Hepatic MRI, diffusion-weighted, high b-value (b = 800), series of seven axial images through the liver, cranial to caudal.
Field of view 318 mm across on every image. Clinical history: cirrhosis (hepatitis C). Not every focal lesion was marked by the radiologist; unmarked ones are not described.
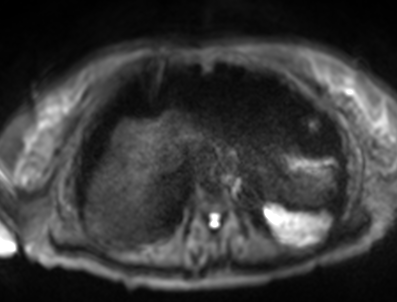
(1/7)
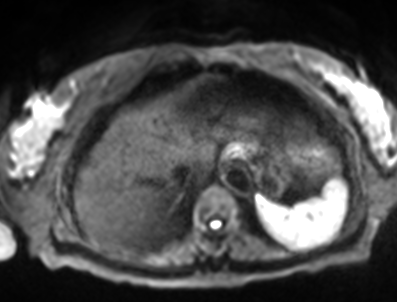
(2/7)
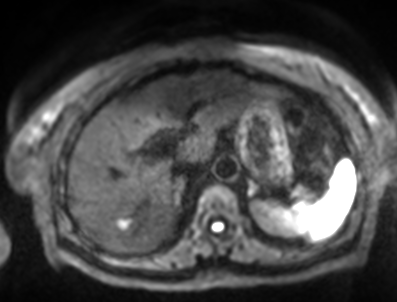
(3/7) A 14 mm nodule in segment 6 is brighter than the liver on high b-value diffusion.
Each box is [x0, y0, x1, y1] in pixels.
Bounding box of the nodule: [117, 219, 131, 230].
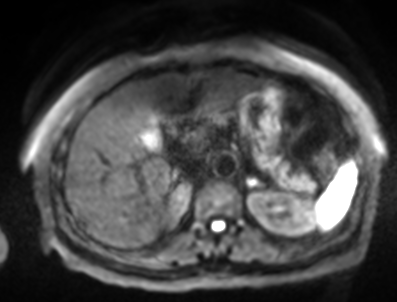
(4/7)
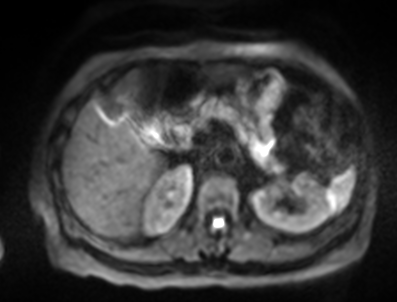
(5/7)
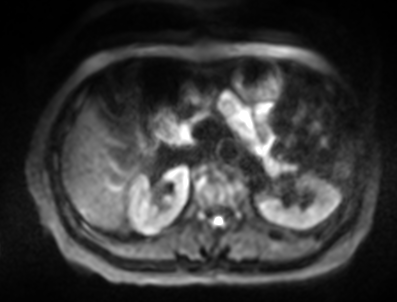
(6/7)
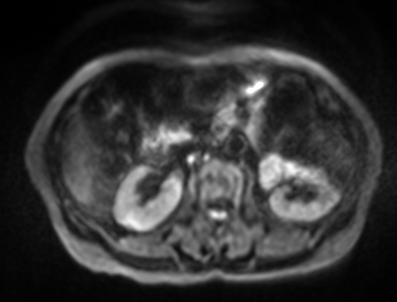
(7/7)
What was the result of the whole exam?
One lesion marked on this exam: 14 mm segment 6 nodule, LR-M, biopsy-proven HCC. Single tumor, very early stage by the Barcelona criteria. Background liver as recorded for the exam: no cirrhotic distortion.